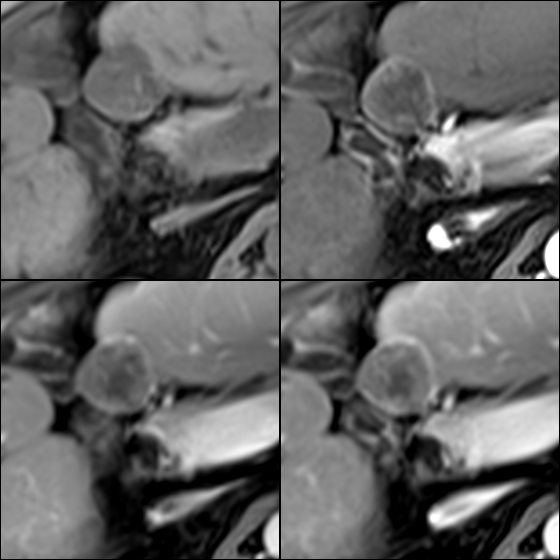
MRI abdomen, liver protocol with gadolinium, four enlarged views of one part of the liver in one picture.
Tiles from left to right. Upper row: pre-contrast T1; arterial phase. Lower row: portal venous phase; delayed phase.
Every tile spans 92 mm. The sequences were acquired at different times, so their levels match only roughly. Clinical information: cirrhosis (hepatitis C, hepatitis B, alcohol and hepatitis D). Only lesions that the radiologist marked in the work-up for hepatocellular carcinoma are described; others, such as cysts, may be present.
Findings: A 26 mm lesion in segment 3 is seen. It is darker than the liver on pre-contrast T1. It is darker than the liver in the arterial phase. It shows washout in the portal venous phase. It shows washout in the delayed phase. The radiologist also recorded an enhancing capsule. Arterial phase hyperenhancement was recorded for this lesion but is not obvious on these views.
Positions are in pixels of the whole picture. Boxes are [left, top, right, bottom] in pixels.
Position of the lesion on the portal venous phase tile: [79, 338, 160, 413].
IMPRESSION: Lesion of 26 mm in segment 3. Major LI-RADS features recorded: arterial phase hyperenhancement, washout and an enhancing capsule. LI-RADS LR-5. Biopsy: poorly differentiated hepatocellular carcinoma.